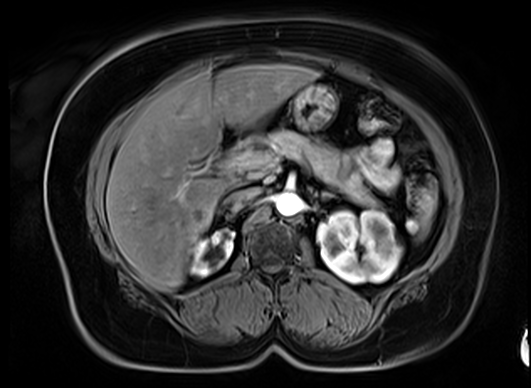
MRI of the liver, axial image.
T1 fat-sat after contrast, arterial phase.
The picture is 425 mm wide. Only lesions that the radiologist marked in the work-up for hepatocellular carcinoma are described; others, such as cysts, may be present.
Findings: There is a lesion of 30 mm in segment VII. It shows arterial phase hyperenhancement.
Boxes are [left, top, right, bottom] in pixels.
The lesion lies within [187, 202, 212, 232].
IMPRESSION: With all sequences, the radiologist's category is LR-5 (definitely HCC). Biopsy showed well differentiated hepatocellular carcinoma.